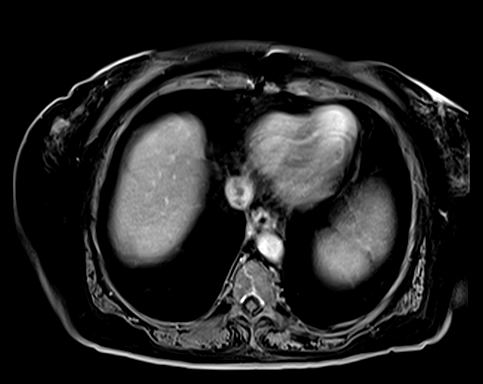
Liver MRI, transverse image.
Fat-suppressed T1, portal venous phase.
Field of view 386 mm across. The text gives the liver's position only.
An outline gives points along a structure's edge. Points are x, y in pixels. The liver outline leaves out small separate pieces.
The outline of the liver runs through 173,120 184,120 191,123 196,128 199,140 199,191 196,203 184,224 183,230 171,248 156,257 142,260 132,257 121,242 120,233 118,231 118,211 123,197 124,186 129,176 130,166 139,147 151,132. Another part of it: 375,193 377,193 383,200 384,212 386,215 386,236 384,239 383,249 379,255 376,255 368,247 363,245 362,242 341,230 341,224 344,221 353,219 363,208 368,199.